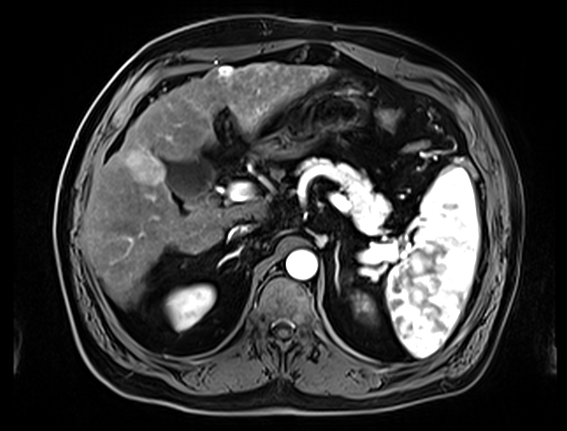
Hepatic MRI, transverse image.
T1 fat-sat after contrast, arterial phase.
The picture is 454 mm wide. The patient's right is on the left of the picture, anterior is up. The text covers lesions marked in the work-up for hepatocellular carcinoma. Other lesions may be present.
Description: This image shows an observation of 4.8 cm in segment 5. It is hyperenhancing in the arterial phase.
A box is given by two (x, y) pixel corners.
The observation lies within (126, 150)-(166, 185).
Summary: Reading of the full exam: LR-5 (definitely HCC). Biopsy: well differentiated hepatocellular carcinoma.